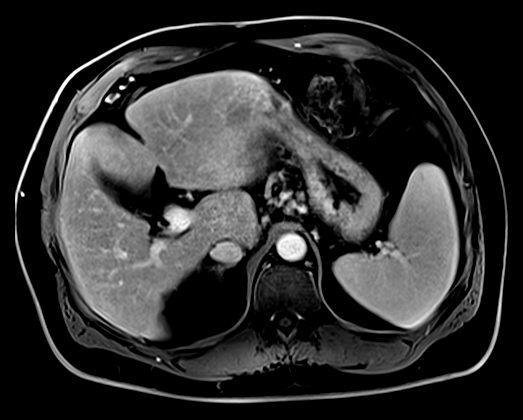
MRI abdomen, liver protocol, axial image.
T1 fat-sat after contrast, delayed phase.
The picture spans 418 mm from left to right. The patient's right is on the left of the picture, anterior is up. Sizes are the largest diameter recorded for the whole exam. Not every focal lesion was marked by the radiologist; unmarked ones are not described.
Reading: There is an observation of 3.2 cm in segment 4. It is about isointense to the liver in the delayed phase. The radiologist also recorded an enhancing capsule in the delayed phase. Washout in the delayed phase was recorded for this lesion and is subtle at most on this image.
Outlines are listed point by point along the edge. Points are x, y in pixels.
The outline of the observation runs through 112,148 121,149 124,152 124,155 128,160 128,169 126,172 121,174 113,174 103,167 103,157 106,154 106,151.
Impression: On the whole exam it was read as LI-RADS category LR-5 (definitely HCC). Diagnosed as hepatocellular carcinoma on imaging.